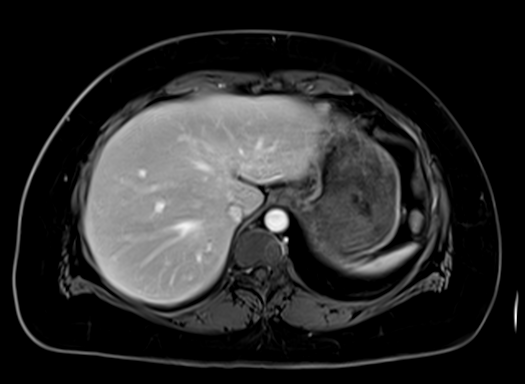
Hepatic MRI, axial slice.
Fat-suppressed T1, portal venous phase.
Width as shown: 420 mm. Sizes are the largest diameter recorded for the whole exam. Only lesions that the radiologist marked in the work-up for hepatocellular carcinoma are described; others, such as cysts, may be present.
Reading: This image shows a 21 mm segment VII observation. It is about isointense to the liver in the portal venous phase and shows no capsule. It is cut away from its widest part here. Washout in the portal venous phase was recorded for this lesion and is subtle at most on this image.
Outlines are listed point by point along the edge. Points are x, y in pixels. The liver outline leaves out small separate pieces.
Outline of the observation: (197, 227) (199, 227) (204, 232) (204, 238) (200, 242) (192, 242) (189, 239) (189, 231) (192, 228).
Summary: Reading of the full exam: LI-RADS LR-5. Biopsy: well differentiated hepatocellular carcinoma.
Liver outline: (195, 94) (302, 95) (320, 103) (324, 107) (324, 123) (322, 125) (322, 142) (319, 151) (319, 159) (317, 161) (317, 168) (307, 178) (297, 183) (261, 184) (259, 186) (260, 199) (258, 201) (258, 206) (244, 221) (234, 241) (230, 245) (224, 264) (224, 276) (220, 285) (208, 298) (181, 311) (156, 311) (154, 309) (146, 309) (140, 304) (122, 296) (112, 285) (102, 271) (90, 240) (89, 198) (94, 182) (95, 155) (97, 153) (97, 149) (107, 138) (146, 107) (163, 100).